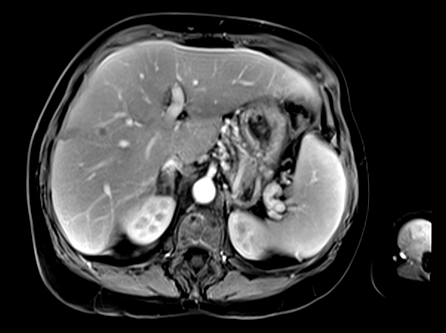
Hepatic MRI, axial slice.
Portal venous phase T1 with fat suppression.
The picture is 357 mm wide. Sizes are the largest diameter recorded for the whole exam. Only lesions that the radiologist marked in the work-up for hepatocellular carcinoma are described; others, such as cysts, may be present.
{"findings": "There is a lesion of 12 mm in segment 8. It is darker than the liver in the portal venous phase. An enhancing capsule in the portal venous phase was recorded for this lesion.",
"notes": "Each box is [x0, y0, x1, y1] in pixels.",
"position": "Bounding box of the lesion: [98, 127, 107, 137]."}